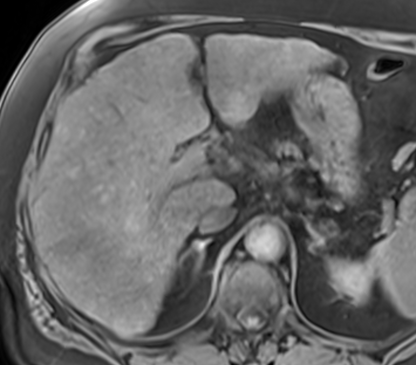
Hepatic MRI with gadolinium, one level of the liver on four sequences.
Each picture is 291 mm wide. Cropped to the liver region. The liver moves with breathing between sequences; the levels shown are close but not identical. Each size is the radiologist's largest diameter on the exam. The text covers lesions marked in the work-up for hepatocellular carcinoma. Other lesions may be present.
1. Unenhanced T1 fat-sat. A 17 mm lesion in segment VI is brighter than the liver on pre-contrast T1.
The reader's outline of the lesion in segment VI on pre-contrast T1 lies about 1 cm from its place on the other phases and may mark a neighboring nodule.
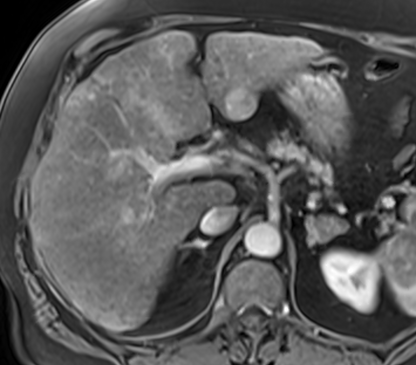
2. Fat-suppressed T1, arterial phase. The lesion in segment VI shows arterial phase hyperenhancement.
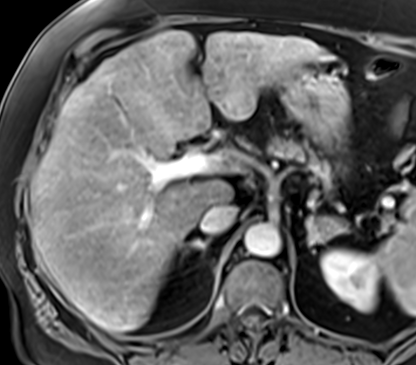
3. Fat-suppressed T1, portal venous phase. The lesion in segment VI is about isointense to the liver in the portal venous phase.
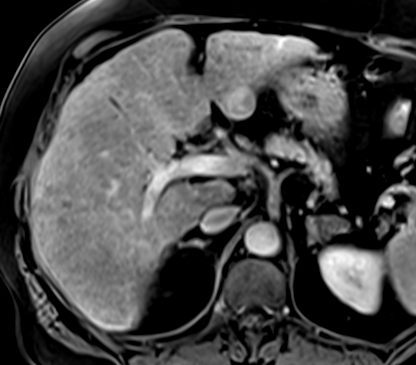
4. Fat-suppressed T1, delayed phase. The lesion in segment VI is about isointense to the liver in the delayed phase and is bordered by an enhancing capsule.
Description: The radiologist also recorded washout, which is at most subtle on these images.
Summary: Lesion of 17 mm in segment VI. Major LI-RADS features recorded: arterial phase hyperenhancement, washout and an enhancing capsule. LR-5 (definitely HCC). HCC by imaging criteria. Also in view: a lesion of 25 mm in segment III (LR-5, HCC by imaging).